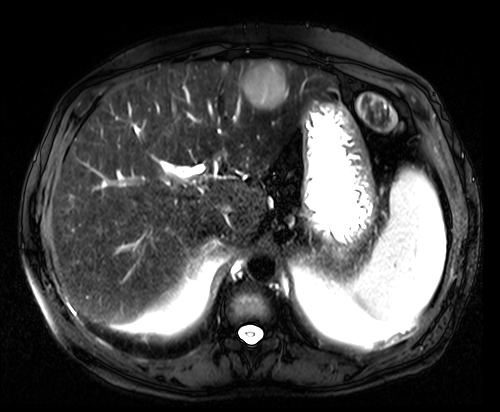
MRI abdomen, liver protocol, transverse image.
Fat-suppressed T2.
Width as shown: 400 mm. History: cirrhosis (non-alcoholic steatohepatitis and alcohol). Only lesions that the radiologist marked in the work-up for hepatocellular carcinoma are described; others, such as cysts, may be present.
Reading: This image shows a lesion of 42 mm in segment 3. It is hyperintense on T2.
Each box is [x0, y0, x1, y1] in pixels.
Position of the lesion: [244, 66, 285, 107].
Summary: On the whole exam it was read as LR-5 (definitely HCC). HCC by imaging criteria.